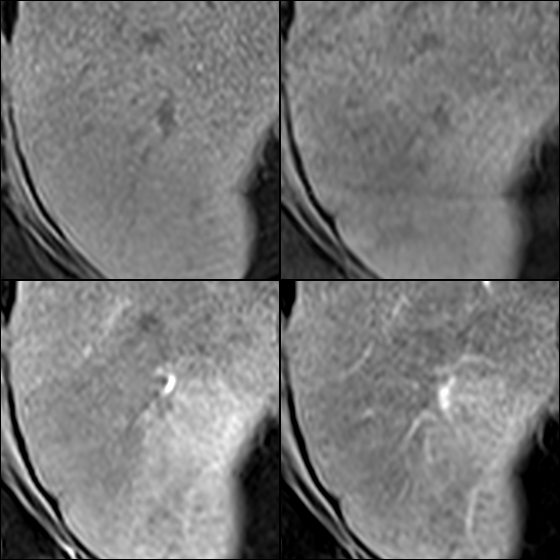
MRI abdomen, liver protocol with gadolinium, a panel of four enlarged axial views of the same region.
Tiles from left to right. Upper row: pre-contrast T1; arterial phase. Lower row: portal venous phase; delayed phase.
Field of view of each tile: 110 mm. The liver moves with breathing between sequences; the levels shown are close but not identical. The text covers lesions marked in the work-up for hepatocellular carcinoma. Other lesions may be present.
- Impression: No hepatocellular carcinoma was diagnosed in this patient. Known cirrhosis.